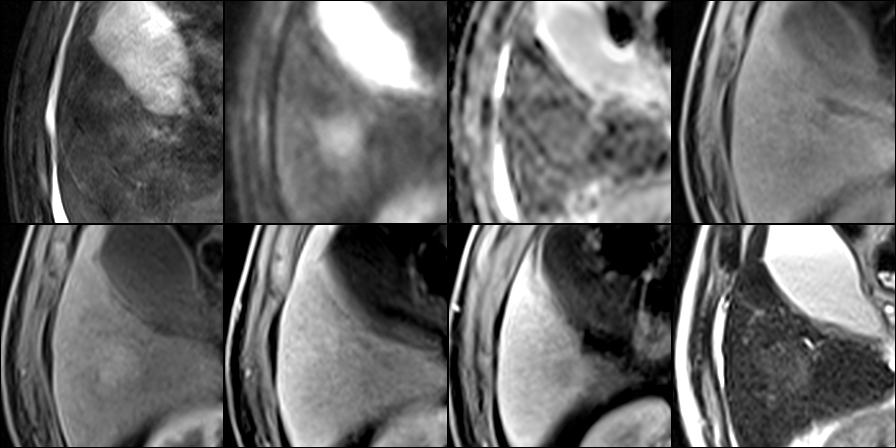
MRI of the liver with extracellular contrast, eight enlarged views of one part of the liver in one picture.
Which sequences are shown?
Top row, left to right: fat-suppressed T2; high-b DWI; ADC map; pre-contrast T1. Bottom row: arterial phase; portal venous phase; delayed phase; T2 HASTE.
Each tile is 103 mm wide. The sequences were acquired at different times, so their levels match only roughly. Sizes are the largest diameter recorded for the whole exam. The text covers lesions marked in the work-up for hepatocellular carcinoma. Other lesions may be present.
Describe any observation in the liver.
A lesion of 30 mm in segment 5 is seen. It has high signal on high b-value diffusion. It can be seen on the ADC map. It is about isointense to the liver on pre-contrast T1. It is hyperenhancing in the arterial phase. It shows washout in the delayed phase. It is cut away from its widest part on these views.
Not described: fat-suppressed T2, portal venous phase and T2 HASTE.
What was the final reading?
Lesion of 30 mm in segment 5. Major LI-RADS features recorded: arterial phase hyperenhancement and washout. LI-RADS category LR-5 (definitely HCC). Diagnosed as hepatocellular carcinoma on imaging.